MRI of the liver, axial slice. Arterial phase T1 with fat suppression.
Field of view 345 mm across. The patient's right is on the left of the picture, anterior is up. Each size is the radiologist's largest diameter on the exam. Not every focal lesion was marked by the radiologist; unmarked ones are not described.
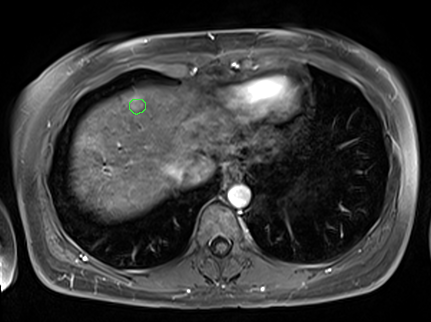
Findings: A nodule of 1.2 cm in segment 4 is seen. It is brighter than the liver in the arterial phase. It is cut away from its widest part here.
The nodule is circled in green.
Summary: With all sequences, the radiologist's category is LR-3, intermediate probability of malignancy. The radiologist's working diagnosis was a dysplastic nodule.